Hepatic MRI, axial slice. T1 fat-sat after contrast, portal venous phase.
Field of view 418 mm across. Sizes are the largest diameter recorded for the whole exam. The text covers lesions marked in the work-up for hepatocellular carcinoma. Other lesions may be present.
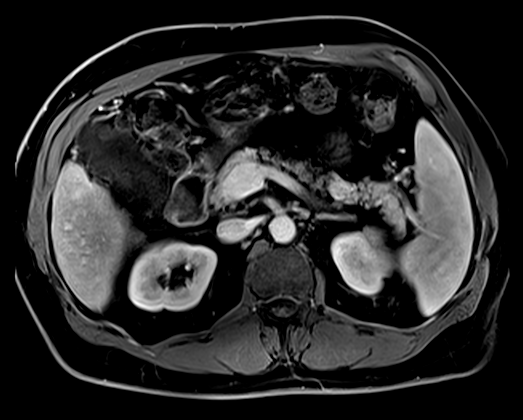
Observation of 1.8 cm in segment 5. It stays brighter than the liver in the portal venous phase (no washout) and has no enhancing capsule. It is cut away from its widest part here.
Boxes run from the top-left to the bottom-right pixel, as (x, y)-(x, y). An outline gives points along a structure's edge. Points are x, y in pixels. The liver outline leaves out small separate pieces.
Position of the observation: (73, 186)-(84, 199). Reading of the full exam: LR-4 (probably HCC). Recorded as a presumed dysplastic nodule; not diagnosed as HCC.
The outline of the liver runs through (70, 168) (77, 168) (83, 183) (88, 188) (97, 189) (103, 195) (108, 207) (119, 219) (120, 224) (128, 237) (113, 258) (110, 276) (108, 278) (107, 295) (100, 305) (95, 305) (74, 286) (66, 273) (63, 260) (60, 257) (56, 244) (56, 209) (58, 206) (58, 198) (60, 196) (61, 183) (66, 172).